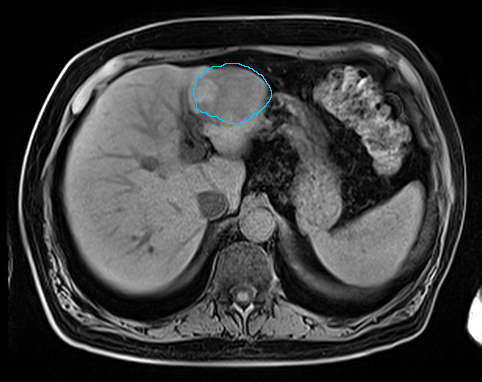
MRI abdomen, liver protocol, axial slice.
Fat-suppressed T1 before contrast.
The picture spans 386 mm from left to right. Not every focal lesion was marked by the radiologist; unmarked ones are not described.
Reading: Lesion of 6.2 cm in segments 2 and 3. It is about isointense to the liver on pre-contrast T1.
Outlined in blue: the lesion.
IMPRESSION: Reading of the full exam: LR-5, definitely HCC. Diagnosed as hepatocellular carcinoma on imaging.